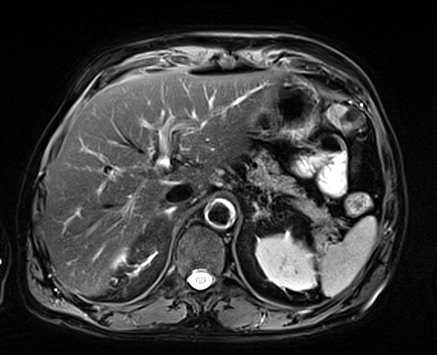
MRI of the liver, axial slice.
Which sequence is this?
Fat-suppressed T2.
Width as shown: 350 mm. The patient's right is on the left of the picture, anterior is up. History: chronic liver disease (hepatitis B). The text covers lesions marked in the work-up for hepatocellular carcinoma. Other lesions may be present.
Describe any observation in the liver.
No HCC was found on this exam.